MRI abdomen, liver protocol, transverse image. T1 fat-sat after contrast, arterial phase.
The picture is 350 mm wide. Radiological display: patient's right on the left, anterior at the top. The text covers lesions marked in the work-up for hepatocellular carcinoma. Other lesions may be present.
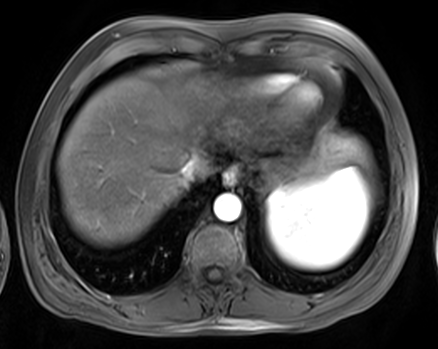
- Findings: Mass of 32 mm in segment VII. It enhances more than the liver in the arterial phase. This slice passes off its center.